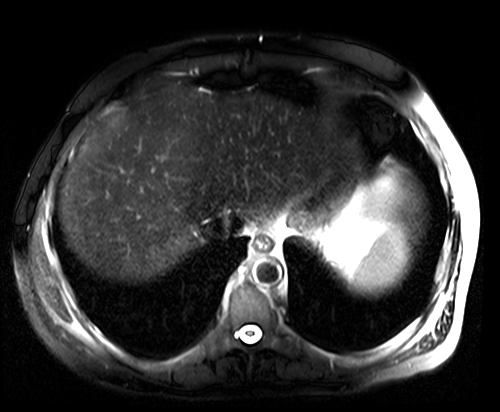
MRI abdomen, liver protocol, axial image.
T2 fat-sat.
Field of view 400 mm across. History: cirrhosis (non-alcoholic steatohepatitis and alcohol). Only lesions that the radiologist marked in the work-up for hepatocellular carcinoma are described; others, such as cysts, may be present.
A 28 mm segment II lesion is seen. It is visible on T2. With all sequences, the radiologist's category is LR-5 (definitely HCC). Diagnosed as hepatocellular carcinoma on imaging.